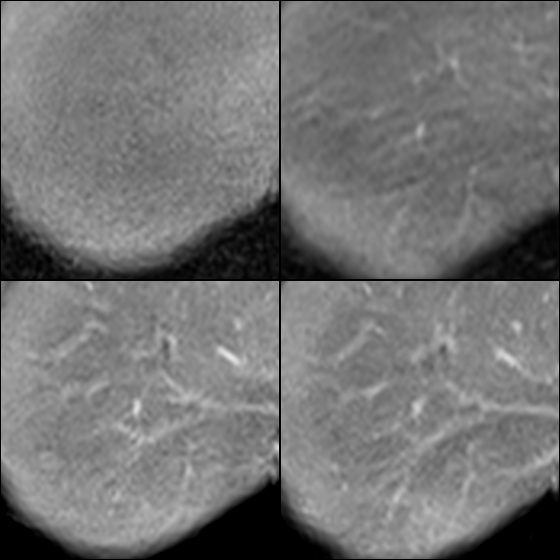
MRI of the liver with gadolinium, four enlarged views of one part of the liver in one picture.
Top row, left to right: pre-contrast T1; arterial phase. Bottom row: portal venous phase; delayed phase.
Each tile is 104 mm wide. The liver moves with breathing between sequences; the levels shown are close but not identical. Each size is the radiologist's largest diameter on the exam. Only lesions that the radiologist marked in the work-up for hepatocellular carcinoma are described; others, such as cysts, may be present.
Conclusion: No HCC was found on this exam. Chronic liver disease without cirrhosis.